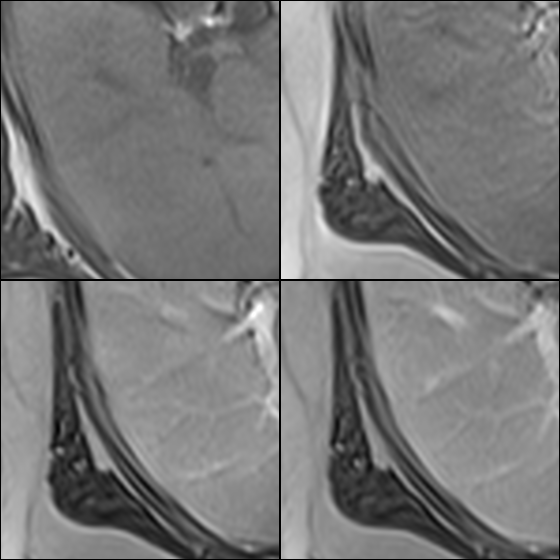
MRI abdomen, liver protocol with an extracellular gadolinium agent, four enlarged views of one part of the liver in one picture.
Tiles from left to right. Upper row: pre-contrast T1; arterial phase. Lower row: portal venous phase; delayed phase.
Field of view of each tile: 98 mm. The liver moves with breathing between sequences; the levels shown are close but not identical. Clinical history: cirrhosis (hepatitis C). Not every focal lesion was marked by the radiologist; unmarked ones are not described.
No hepatocellular carcinoma was diagnosed in this patient.